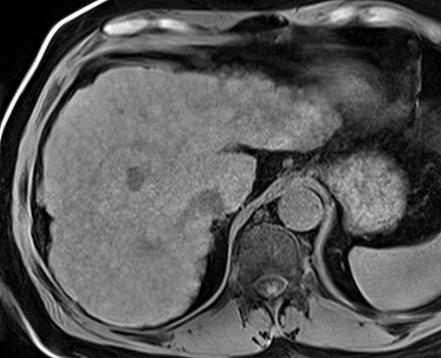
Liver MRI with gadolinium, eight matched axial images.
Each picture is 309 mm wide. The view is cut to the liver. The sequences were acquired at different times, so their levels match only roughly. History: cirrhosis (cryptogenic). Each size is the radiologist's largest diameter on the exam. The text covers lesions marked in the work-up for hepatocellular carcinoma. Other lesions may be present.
(1/8) Pre-contrast T1 with fat suppression. The nodule of 1.0 cm in segment 2 has no correlate on pre-contrast T1.
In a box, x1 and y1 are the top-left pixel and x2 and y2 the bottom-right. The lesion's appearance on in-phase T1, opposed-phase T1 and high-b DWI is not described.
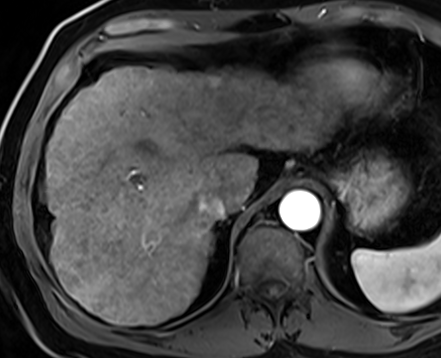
(2/8) Fat-suppressed T1, arterial phase. The nodule in segment 2 is hyperenhancing in the arterial phase. Position of the nodule in segment 2: x1=209 y1=77 x2=220 y2=87.
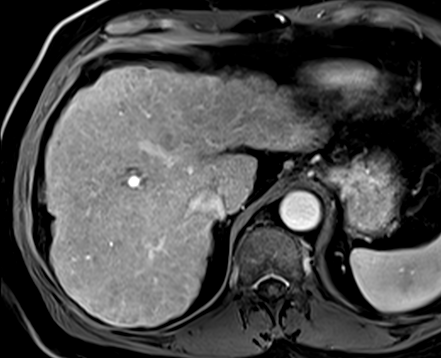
(3/8) T1 fat-sat after contrast, portal venous phase. The nodule in segment 2 has no correlate in the portal venous phase.
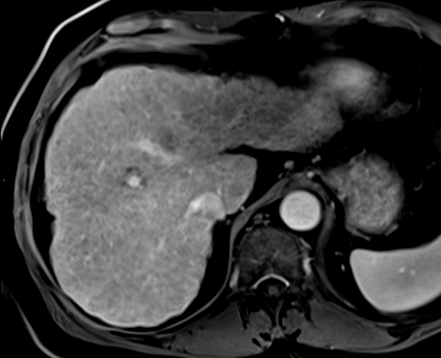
(4/8) Delayed phase T1 with fat suppression. The nodule in segment 2 is not visible in the delayed phase.
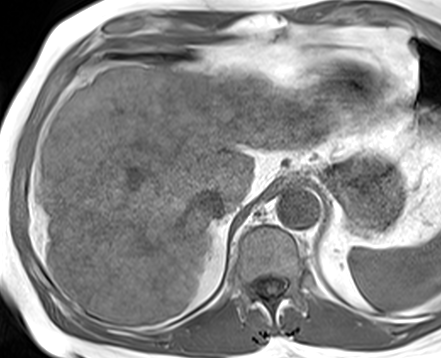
(5/8) T1 in-phase.
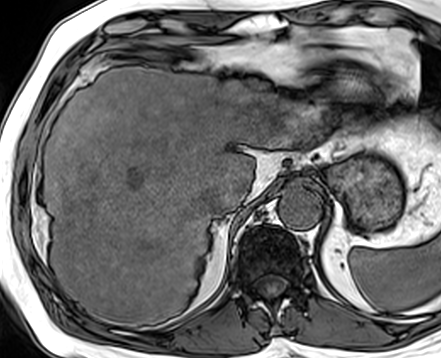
(6/8) Opposed-phase T1.
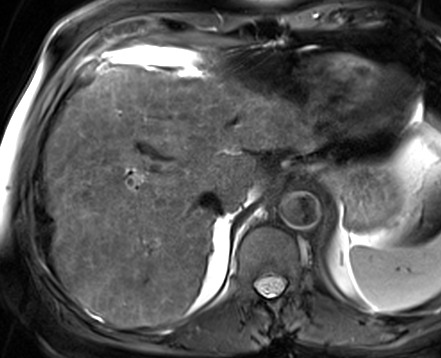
(7/8) T2 with fat suppression. The nodule in segment 2 has no correlate on T2.
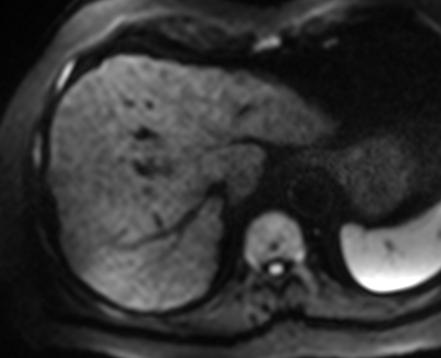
(8/8) Diffusion-weighted, high b-value (b = 800 s/mm²).
Description: It is small, is seen only after contrast and enhances in the arterial phase without washout, which fits nodule-like arterial phase hyperenhancement (NAPH).
IMPRESSION: Nodule of 1.0 cm in segment 2. LI-RADS LR-3. The radiologist's working diagnosis was a dysplastic nodule. Another marked finding is a 3.1 cm segment 4 mass (LR-5, HCC by imaging).